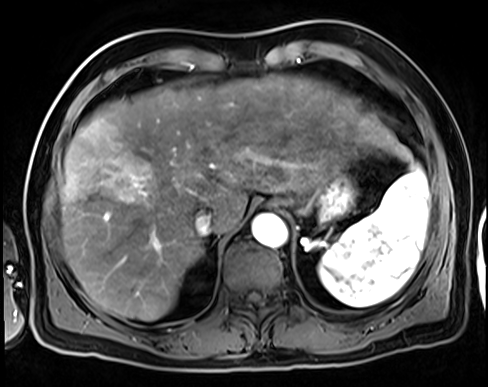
Liver MRI, transverse image.
T1 fat-sat after contrast, arterial phase.
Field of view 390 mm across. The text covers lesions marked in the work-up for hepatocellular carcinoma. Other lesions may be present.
{"findings": "A 70 mm segment 8 mass is seen. It is hyperenhancing in the arterial phase.",
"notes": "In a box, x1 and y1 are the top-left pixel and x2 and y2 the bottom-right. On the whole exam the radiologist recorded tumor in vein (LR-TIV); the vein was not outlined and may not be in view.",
"position": "Bounding box of the mass: x1=100 y1=143 x2=156 y2=205.", "impression": "Recorded as hepatocellular carcinoma."}